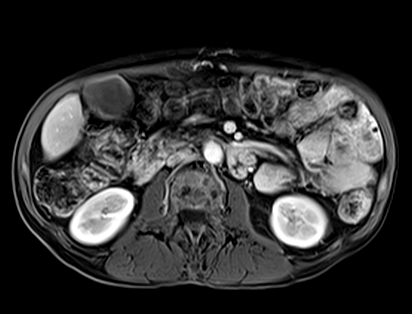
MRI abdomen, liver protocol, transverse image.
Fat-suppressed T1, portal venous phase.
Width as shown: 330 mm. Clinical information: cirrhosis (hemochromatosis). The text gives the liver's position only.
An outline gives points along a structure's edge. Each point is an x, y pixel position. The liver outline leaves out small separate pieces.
The outline of the liver runs through 71,95 78,96 80,102 79,132 77,134 76,141 60,157 47,159 44,153 44,119 50,108 62,99.